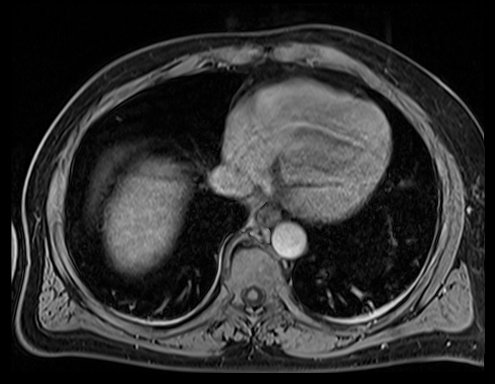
Hepatic MRI, fat-suppressed T1, arterial phase, seven axial slices through the liver from superior to inferior.
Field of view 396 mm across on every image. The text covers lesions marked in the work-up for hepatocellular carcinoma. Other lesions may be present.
1.
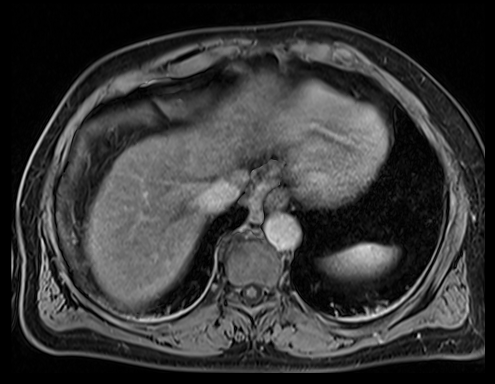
2.
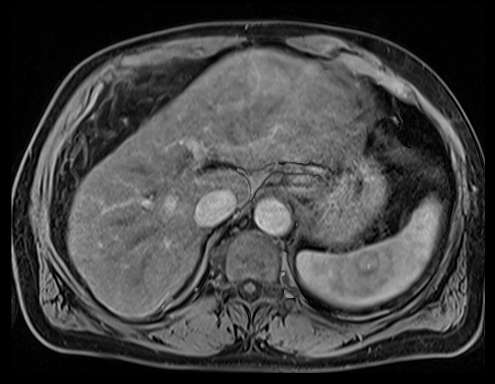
3. A 2.1 cm lesion in segment VI enhances more than the liver in the arterial phase.
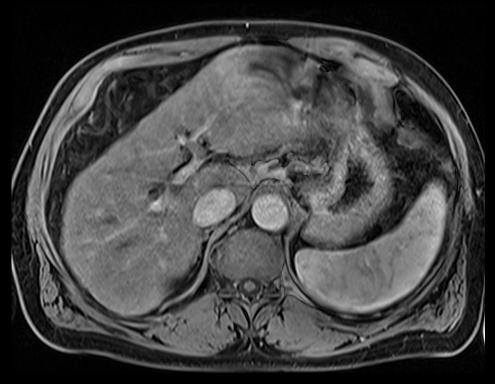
4.
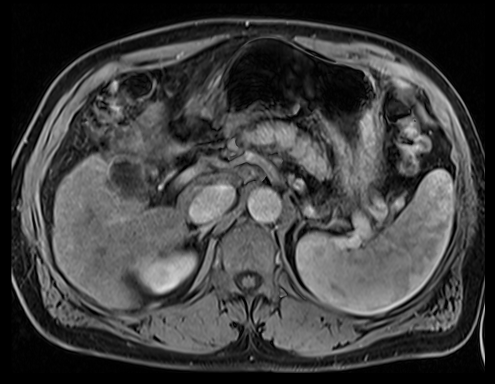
5.
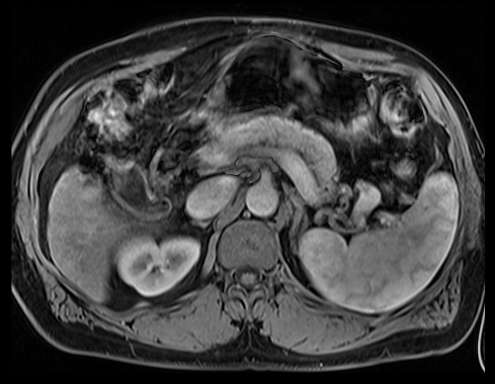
6.
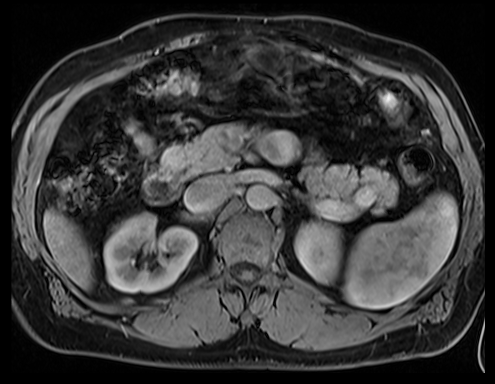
7.
IMPRESSION: One lesion marked on this exam: 2.1 cm lesion in segment VI, LR-5, biopsy-proven HCC. Single tumor, early stage by the Barcelona criteria. Known cirrhosis. The radiologist recorded moderate cirrhotic distortion and varices as a sign of portal hypertension.